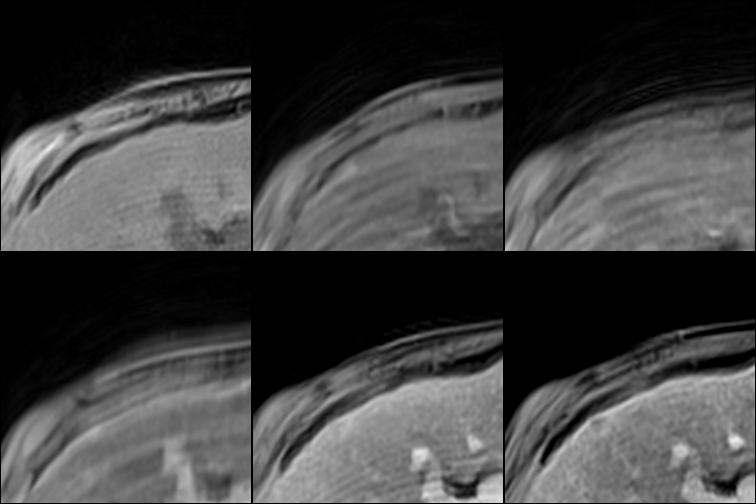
Hepatic MRI with extracellular contrast, six enlarged views of one part of the liver in one picture.
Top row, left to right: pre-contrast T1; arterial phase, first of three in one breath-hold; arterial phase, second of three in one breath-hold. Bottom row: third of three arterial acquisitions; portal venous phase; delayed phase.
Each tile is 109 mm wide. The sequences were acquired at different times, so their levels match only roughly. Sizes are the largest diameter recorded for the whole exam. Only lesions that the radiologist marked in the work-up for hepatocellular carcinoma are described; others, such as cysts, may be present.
A 1.1 cm nodule in segment 5 is seen. It enhances more than the liver in the arterial phase. It is about isointense to the liver in the delayed phase and has an enhancing capsule. It cannot be told from the liver on pre-contrast T1 or in the portal venous phase. Washout in the delayed phase was recorded for this lesion and is subtle at most on these views. Major features: arterial phase hyperenhancement, washout and an enhancing capsule. LR-5, definitely HCC. Diagnosed as hepatocellular carcinoma on imaging.